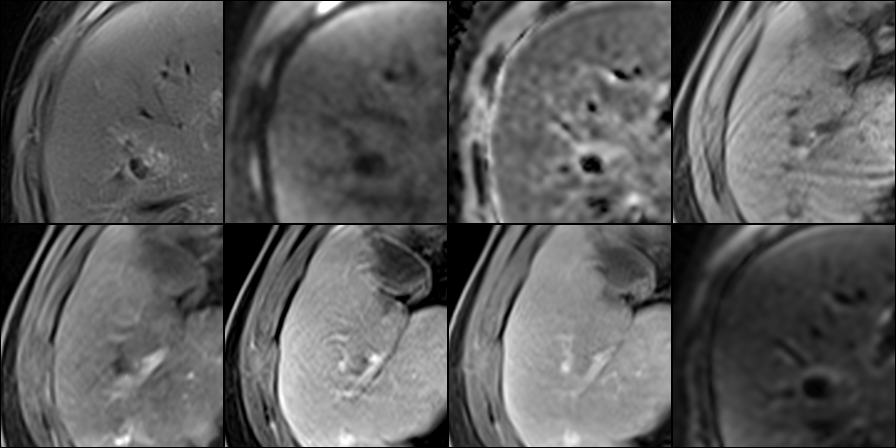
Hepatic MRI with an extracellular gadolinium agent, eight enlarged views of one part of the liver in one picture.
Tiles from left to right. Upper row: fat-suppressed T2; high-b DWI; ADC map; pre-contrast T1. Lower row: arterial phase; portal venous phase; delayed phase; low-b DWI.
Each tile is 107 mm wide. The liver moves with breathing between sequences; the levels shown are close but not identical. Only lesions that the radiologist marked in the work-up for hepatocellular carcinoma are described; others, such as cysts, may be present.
No hepatocellular carcinoma was diagnosed in this patient. Known cirrhosis.